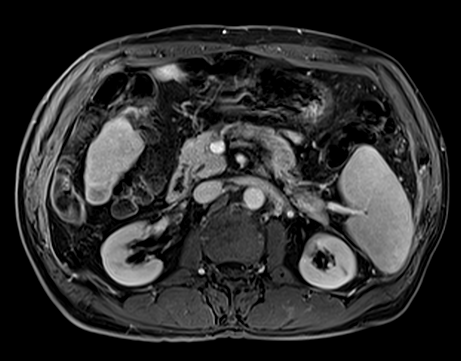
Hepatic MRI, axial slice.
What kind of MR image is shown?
Fat-suppressed T1, delayed phase.
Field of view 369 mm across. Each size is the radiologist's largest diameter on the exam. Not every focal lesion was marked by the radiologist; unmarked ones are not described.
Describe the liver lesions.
A 23 mm segment VI lesion is seen. It shows washout in the delayed phase. The radiologist also recorded an enhancing capsule in the delayed phase.
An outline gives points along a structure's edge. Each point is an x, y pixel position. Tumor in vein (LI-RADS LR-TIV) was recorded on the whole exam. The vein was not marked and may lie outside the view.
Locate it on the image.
Outline of the lesion: (90, 185) (105, 185) (110, 191) (108, 198) (103, 203) (92, 202) (86, 196) (86, 189).
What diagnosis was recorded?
Recorded as hepatocellular carcinoma.